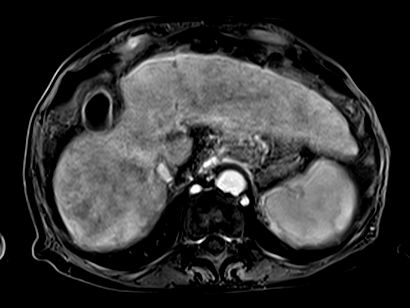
Hepatic MRI, axial slice.
T1 fat-sat after contrast, portal venous phase.
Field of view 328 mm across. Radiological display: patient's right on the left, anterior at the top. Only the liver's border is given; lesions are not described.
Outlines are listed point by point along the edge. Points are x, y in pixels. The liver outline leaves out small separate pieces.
Liver outline: 163,56 226,58 310,89 341,114 355,143 355,148 351,152 346,152 329,147 305,135 275,134 216,120 195,120 187,125 187,129 183,133 184,136 190,139 190,150 181,162 173,164 175,168 173,175 165,162 158,162 154,166 154,175 164,182 166,187 165,206 157,221 143,235 121,247 87,247 79,243 69,233 59,211 56,200 56,164 62,154 80,136 106,135 114,132 123,124 127,116 127,95 123,80 141,65.